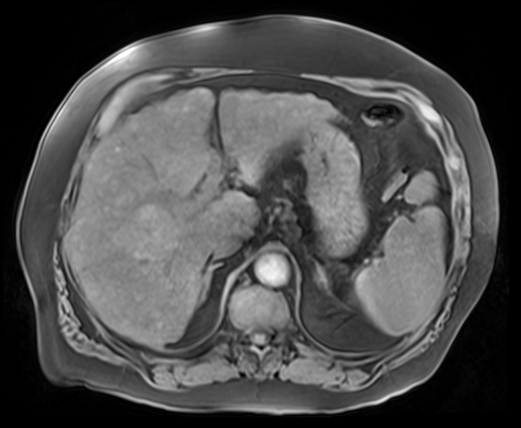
Liver MRI, axial image.
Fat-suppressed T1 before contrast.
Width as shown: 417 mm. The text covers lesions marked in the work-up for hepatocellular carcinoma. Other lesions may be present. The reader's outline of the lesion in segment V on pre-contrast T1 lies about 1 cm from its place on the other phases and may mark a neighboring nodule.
This image shows a lesion in segment V. It is brighter than the liver on pre-contrast T1.